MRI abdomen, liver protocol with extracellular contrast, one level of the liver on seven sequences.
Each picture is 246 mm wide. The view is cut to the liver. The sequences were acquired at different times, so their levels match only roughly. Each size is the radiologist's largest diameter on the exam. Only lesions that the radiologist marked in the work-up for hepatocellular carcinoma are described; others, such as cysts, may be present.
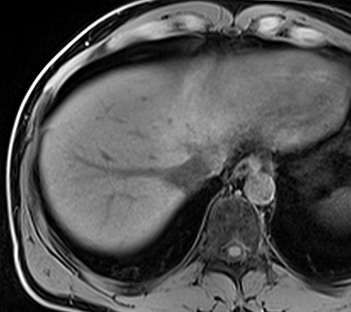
Image 1 of 7: Fat-suppressed T1 before contrast.
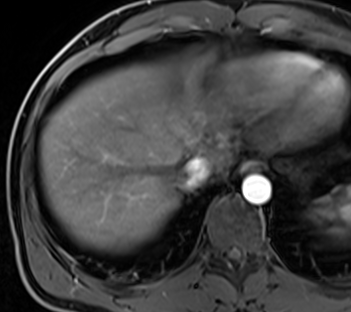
Image 2 of 7: Arterial phase T1 with fat suppression.
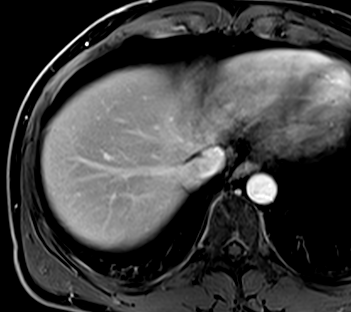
Image 3 of 7: T1 fat-sat after contrast, portal venous phase.
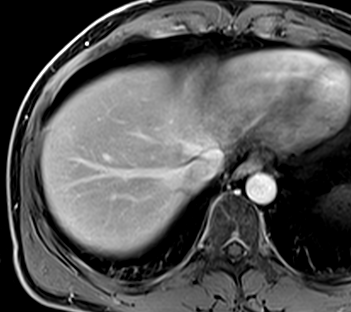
Image 4 of 7: Delayed phase T1 with fat suppression.
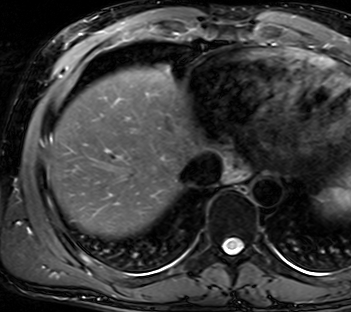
Image 5 of 7: Fat-suppressed T2.
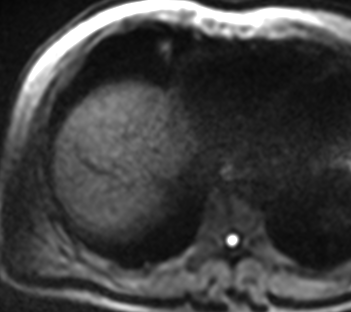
Image 6 of 7: Diffusion-weighted, high b-value, b800.
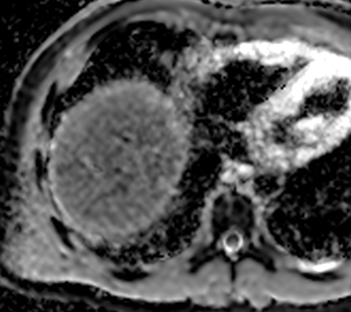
Image 7 of 7: Apparent diffusion coefficient map.
IMPRESSION: No hepatocellular carcinoma was diagnosed in this patient. No cirrhosis was recorded.